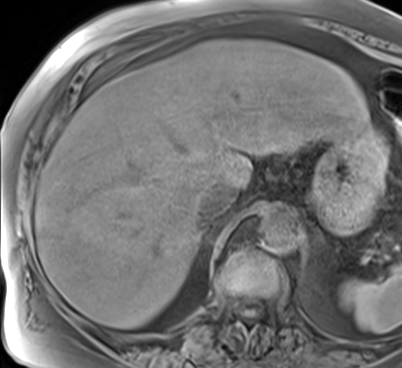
Hepatic MRI with an extracellular gadolinium agent, six matched axial images.
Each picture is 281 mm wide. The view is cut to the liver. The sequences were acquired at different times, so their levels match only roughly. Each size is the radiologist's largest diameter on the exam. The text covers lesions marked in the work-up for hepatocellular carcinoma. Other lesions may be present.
Image 1: Unenhanced T1 fat-sat. A 13 mm segment 8 nodule is visible on pre-contrast T1.
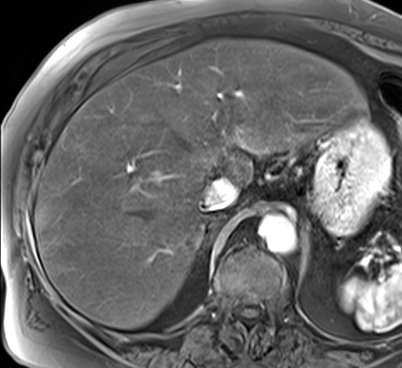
Image 2: T1 fat-sat after contrast, arterial phase. The nodule in segment 8 is hyperenhancing in the arterial phase.
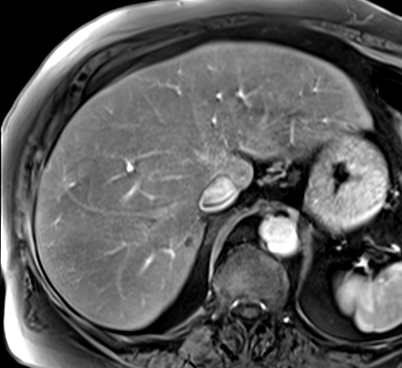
Image 3: T1 fat-sat after contrast, portal venous phase. The nodule in segment 8 is partly darker than the liver in the portal venous phase (subtle washout) and has an enhancing capsule.
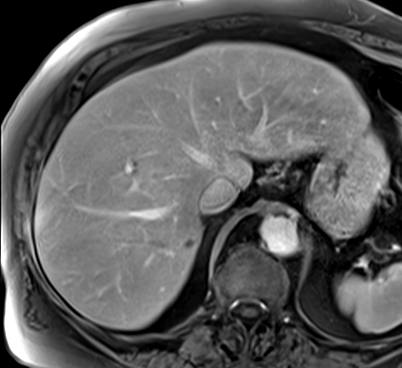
Image 4: Fat-suppressed T1, delayed phase. The nodule in segment 8 shows subtle washout in the delayed phase and is bordered by an enhancing capsule.
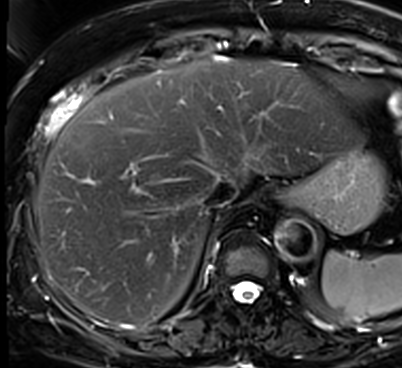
Image 5: T2 with fat suppression. The nodule in segment 8 is mildly hyperintense on T2.
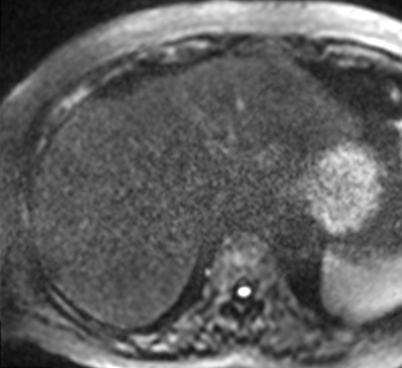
Image 6: Diffusion-weighted, high b-value (b = 800 s/mm²). The nodule in segment 8 is not visible on high b-value diffusion.
It is cut away from its widest part on these views. Further features on the exam: fat in the lesion. LI-RADS LR-5. HCC by imaging criteria. Another marked finding is a 12 mm segment 6 nodule (LR-5, HCC by imaging).